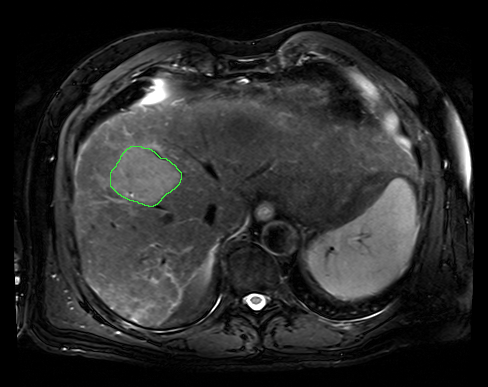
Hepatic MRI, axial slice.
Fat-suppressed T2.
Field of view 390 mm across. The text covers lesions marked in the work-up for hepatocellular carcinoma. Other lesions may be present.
This image shows a 70 mm lesion in segment VIII. It is mildly hyperintense on T2.
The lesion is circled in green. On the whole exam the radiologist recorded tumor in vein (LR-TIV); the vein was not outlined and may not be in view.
Recorded as hepatocellular carcinoma.